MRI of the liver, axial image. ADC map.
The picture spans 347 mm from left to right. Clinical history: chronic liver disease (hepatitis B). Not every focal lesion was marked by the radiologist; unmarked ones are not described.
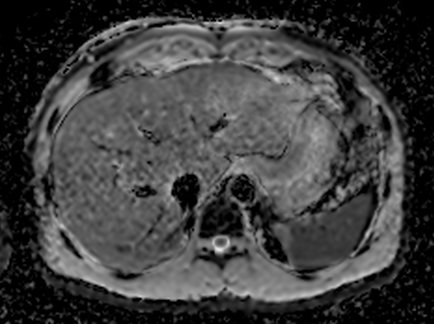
This patient had no HCC.